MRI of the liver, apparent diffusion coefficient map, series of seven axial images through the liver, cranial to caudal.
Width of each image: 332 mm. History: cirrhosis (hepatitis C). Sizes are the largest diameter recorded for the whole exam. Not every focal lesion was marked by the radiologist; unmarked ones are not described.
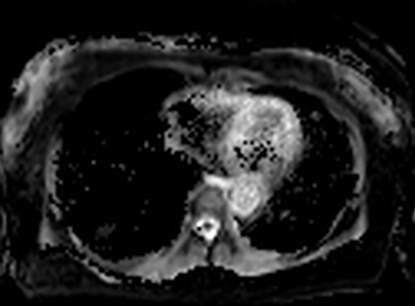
1.
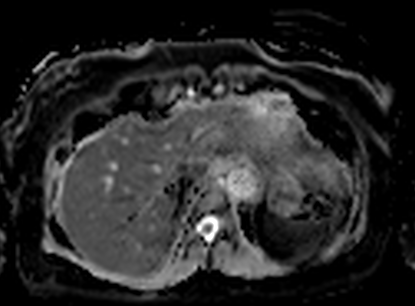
2.
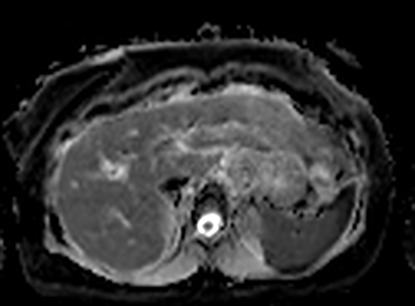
3.
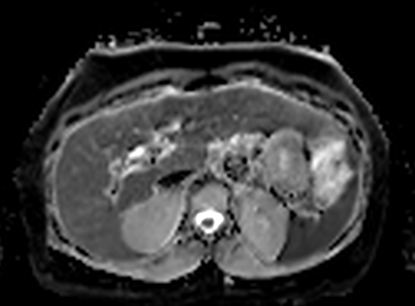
4.
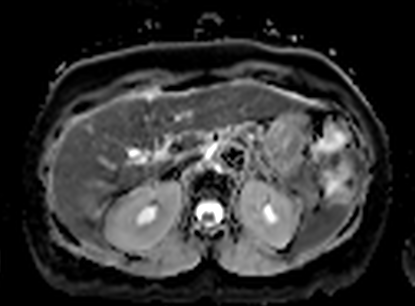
5.
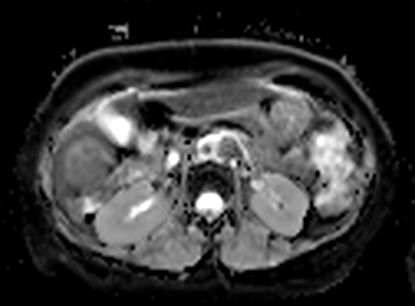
6. A 4.7 cm segment 5 observation has a higher ADC than the liver.
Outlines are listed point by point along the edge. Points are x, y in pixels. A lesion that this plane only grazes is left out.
Outline of the observation: 83,138 94,138 114,159 114,162 108,165 107,176 100,183 96,183 93,186 73,186 66,179 66,152 77,141 80,141.
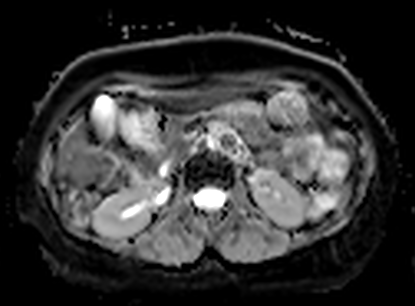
7.
{"impression": "Marked on the whole exam (one): 4.7 cm observation in segment 5, LR-5, biopsy-proven HCC. Single tumor, early stage by the Barcelona criteria. Background liver as recorded for the exam: mild cirrhotic distortion."}